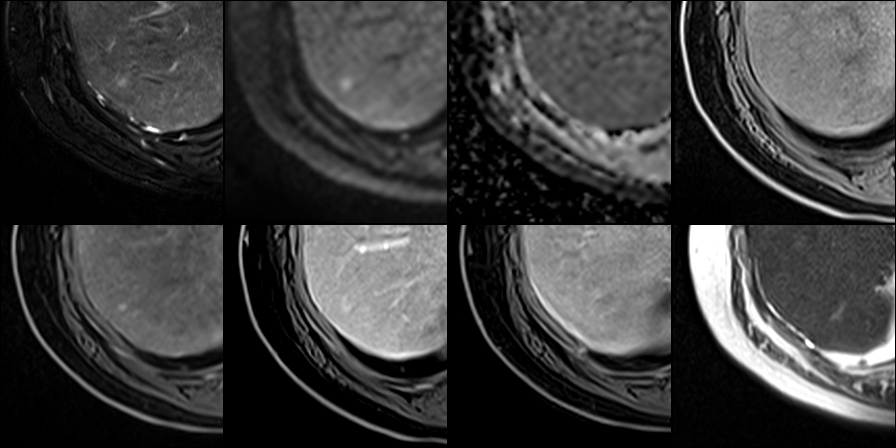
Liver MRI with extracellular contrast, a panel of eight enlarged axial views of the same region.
Top row, left to right: fat-suppressed T2; high-b DWI; ADC map; pre-contrast T1. Bottom row: arterial phase; portal venous phase; delayed phase; T2 HASTE.
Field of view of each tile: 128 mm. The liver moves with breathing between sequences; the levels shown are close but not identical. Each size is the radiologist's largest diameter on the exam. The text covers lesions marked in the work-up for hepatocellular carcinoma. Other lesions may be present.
This image shows a 6 mm segment 6 nodule. It has high signal on T2. It is hyperintense on high b-value diffusion. It shows arterial phase hyperenhancement. It stays brighter than the liver in the portal venous phase (no washout) and has no enhancing capsule. It has no correlate on the ADC map, on pre-contrast T1 or in the delayed phase.
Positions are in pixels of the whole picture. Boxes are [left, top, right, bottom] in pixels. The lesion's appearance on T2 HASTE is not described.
On the arterial phase tile, the nodule lies within [118, 303, 127, 311]. Major LI-RADS features recorded: arterial phase hyperenhancement. LR-4 (probably HCC). The major features alone give LR-3; ancillary features allow a step up to LR-4. Recorded as a presumed dysplastic nodule; not diagnosed as HCC.